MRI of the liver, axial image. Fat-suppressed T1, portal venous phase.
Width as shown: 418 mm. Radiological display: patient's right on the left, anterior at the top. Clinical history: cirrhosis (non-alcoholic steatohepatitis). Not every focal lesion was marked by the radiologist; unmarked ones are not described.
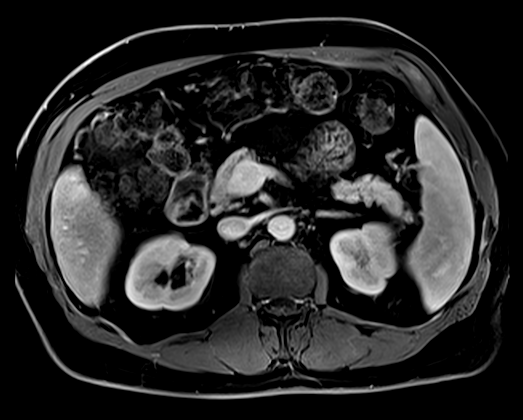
- Findings: An 18 mm lesion in segment 5 is seen. It stays brighter than the liver in the portal venous phase (no washout) and shows no capsule.
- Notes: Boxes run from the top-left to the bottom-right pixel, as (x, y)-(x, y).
- Position: The lesion lies within (68, 184)-(84, 201).